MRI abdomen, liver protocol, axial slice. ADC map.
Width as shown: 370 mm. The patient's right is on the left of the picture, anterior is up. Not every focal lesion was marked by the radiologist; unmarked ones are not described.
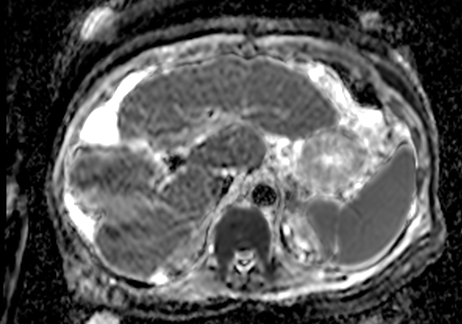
Impression: No HCC was found on this exam. Background: cirrhosis.